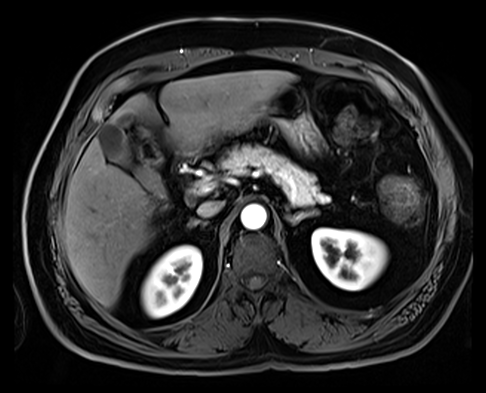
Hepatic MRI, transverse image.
Fat-suppressed T1, arterial phase.
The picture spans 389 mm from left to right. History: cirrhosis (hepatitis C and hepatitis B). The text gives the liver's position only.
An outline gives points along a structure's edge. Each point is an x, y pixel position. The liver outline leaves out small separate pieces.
The liver's border passes through 96,138 104,163 107,166 128,175 129,178 142,191 149,194 153,200 146,219 145,234 126,257 117,282 116,291 109,302 102,300 89,287 81,273 80,266 75,257 74,247 72,245 71,226 69,224 69,201 71,199 71,194 74,190 83,163. Another part of it: 262,76 288,76 289,81 286,82 281,89 261,101 244,115 216,128 214,131 207,134 199,143 186,150 173,144 173,142 150,119 142,116 120,115 111,122 117,113 124,107 136,98 150,92 157,111 169,127 172,124 172,118 161,101 161,95 165,87 205,83 207,81 222,80 226,78.